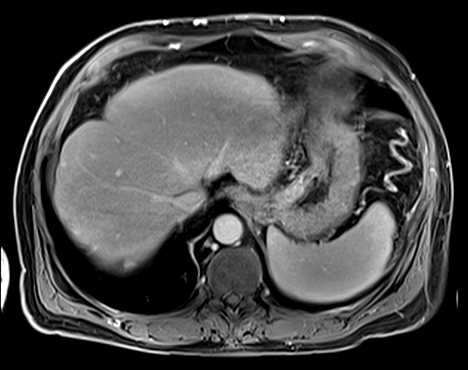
MRI abdomen, liver protocol, axial image.
Portal venous phase T1 with fat suppression.
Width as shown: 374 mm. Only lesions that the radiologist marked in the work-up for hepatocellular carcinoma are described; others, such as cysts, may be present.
- Findings: A 1.5 cm lesion in segment VII is seen. It shows no washout in the portal venous phase and has no enhancing capsule. It is cut away from its widest part here.
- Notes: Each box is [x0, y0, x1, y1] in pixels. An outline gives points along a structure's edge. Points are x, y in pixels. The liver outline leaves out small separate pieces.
- Position: The lesion lies within [124, 258, 134, 269].
- Impression: Reading of the full exam: LR-2 (probably benign). Final label: hemangioma.
The outline of the liver runs through 197,66 227,66 251,77 264,80 276,93 282,117 282,144 279,165 275,176 264,187 258,188 251,183 239,181 230,169 222,169 206,178 203,178 200,181 200,188 197,190 182,190 170,196 153,196 151,200 154,203 173,204 185,215 175,222 168,233 159,241 153,252 141,264 125,272 110,269 90,257 81,248 60,218 56,205 56,190 59,184 60,165 62,163 62,155 65,151 66,144 71,136 81,127 90,123 106,123 108,121 106,117 106,107 115,96 145,80 165,72 176,71 184,68 195,68.